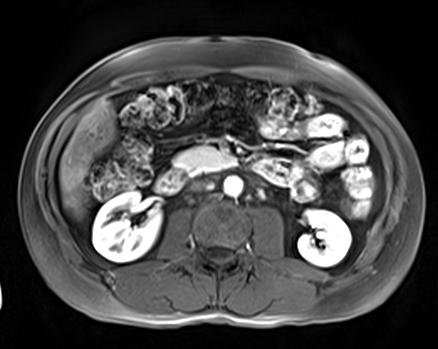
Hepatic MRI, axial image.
Fat-suppressed T1, arterial phase.
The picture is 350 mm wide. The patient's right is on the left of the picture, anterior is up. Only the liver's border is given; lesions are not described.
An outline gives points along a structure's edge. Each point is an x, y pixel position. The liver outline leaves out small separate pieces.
Liver outline: 103,102 108,103 115,123 115,132 106,148 93,156 88,171 83,176 83,180 81,182 82,186 78,195 74,199 64,189 64,179 62,177 64,154 82,118 88,112 96,109.